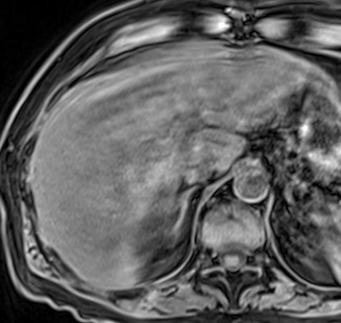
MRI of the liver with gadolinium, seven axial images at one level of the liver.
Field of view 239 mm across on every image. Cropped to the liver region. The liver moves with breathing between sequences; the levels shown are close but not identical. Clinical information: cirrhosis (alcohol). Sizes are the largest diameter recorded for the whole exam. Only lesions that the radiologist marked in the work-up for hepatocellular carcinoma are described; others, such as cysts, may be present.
Image 1 of 7: Pre-contrast T1 with fat suppression. A lesion in segments II and IV is about isointense to the liver on pre-contrast T1.
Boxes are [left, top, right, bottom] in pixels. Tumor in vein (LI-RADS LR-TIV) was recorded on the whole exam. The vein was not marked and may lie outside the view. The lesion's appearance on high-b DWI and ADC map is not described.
The lesion lies within [182, 102, 230, 147].
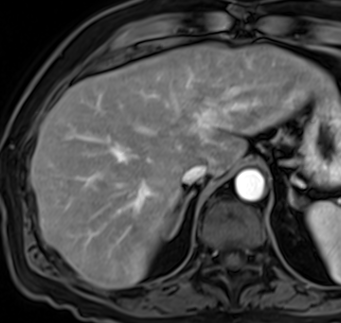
Image 2 of 7: T1 fat-sat after contrast, arterial phase. The lesion shows arterial phase hyperenhancement. The lesion lies within [182, 100, 230, 146].
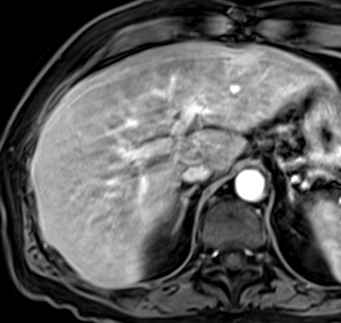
Image 3 of 7: Portal venous phase T1 with fat suppression. The lesion shows washout in the portal venous phase and has an enhancing capsule. Bounding box of the lesion: [182, 100, 230, 146].
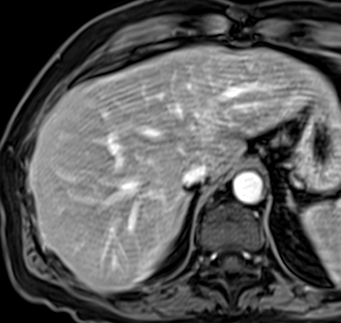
Image 4 of 7: T1 fat-sat after contrast, delayed phase. The lesion is about isointense to the liver in the delayed phase. Bounding box of the lesion: [181, 103, 229, 149].
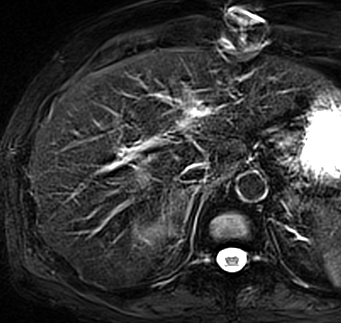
Image 5 of 7: T2 with fat suppression. The lesion is mildly hyperintense on T2. The lesion lies within [180, 99, 232, 151].
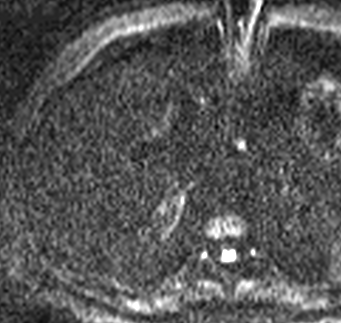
Image 6 of 7: Diffusion-weighted, high b-value, b800.
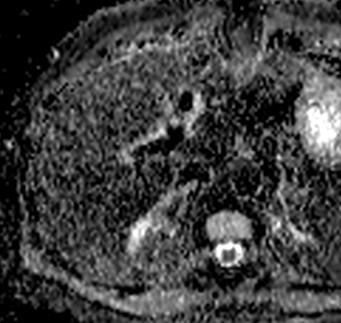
Image 7 of 7: ADC map.
Impression: Lesion in segments II and IV. Biopsy: well differentiated hepatocellular carcinoma.